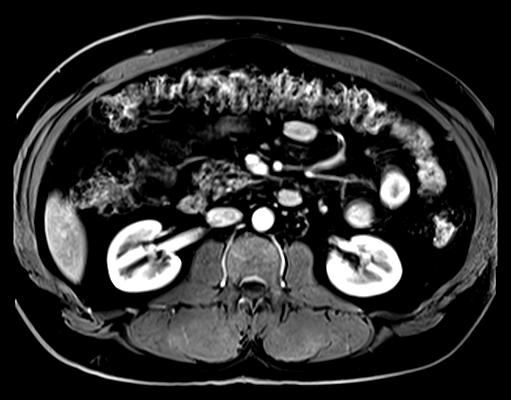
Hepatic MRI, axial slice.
Fat-suppressed T1, portal venous phase.
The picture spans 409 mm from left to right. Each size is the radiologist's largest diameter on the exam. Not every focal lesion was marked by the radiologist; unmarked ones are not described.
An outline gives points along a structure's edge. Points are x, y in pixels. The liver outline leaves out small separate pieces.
The outline of the liver runs through (55, 195) (59, 196) (73, 213) (78, 226) (81, 245) (83, 247) (83, 263) (81, 265) (81, 271) (78, 279) (74, 279) (60, 267) (49, 241) (48, 202).